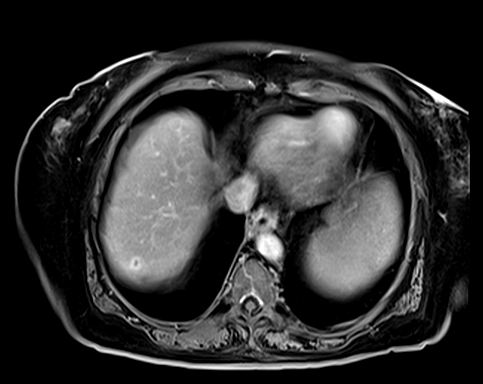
Hepatic MRI, fat-suppressed T1, delayed phase, seven axial slices through the liver from superior to inferior.
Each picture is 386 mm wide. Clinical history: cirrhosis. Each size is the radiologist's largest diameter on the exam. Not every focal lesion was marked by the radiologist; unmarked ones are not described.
Image 1: An observation of 12 mm in segment 7 remains hyperintense to the liver in the delayed phase without washout and has an enhancing capsule.
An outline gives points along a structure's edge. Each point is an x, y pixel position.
The outline of the observation in segment 7 runs through 133,257 135,257 140,264 140,266 134,270 130,267.
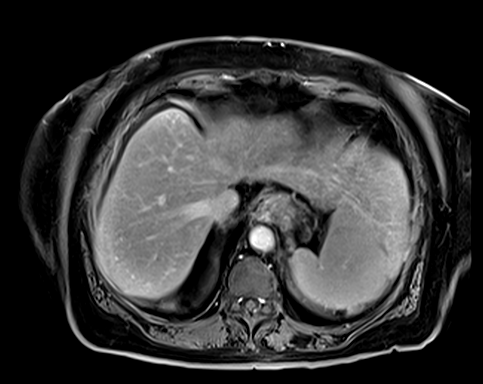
Image 2
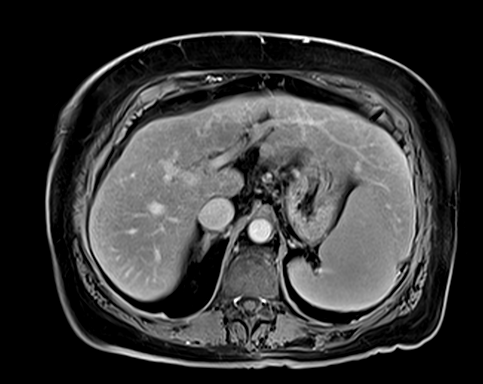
Image 3
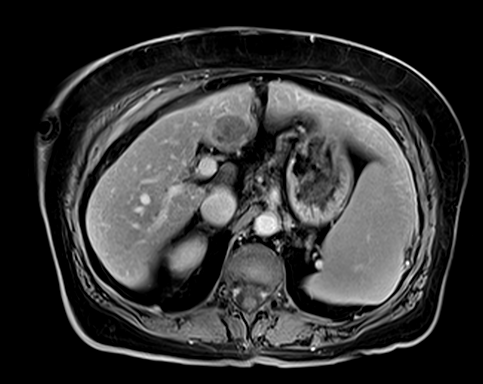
Image 4: A 44 mm segment 4 observation shows washout in the delayed phase. Outline of the observation in segment 4: 222,114 239,114 243,117 246,117 257,129 257,133 254,139 246,141 235,150 224,150 216,147 212,141 212,129 219,116.
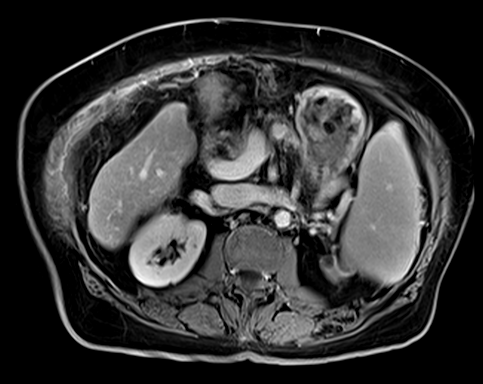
Image 5
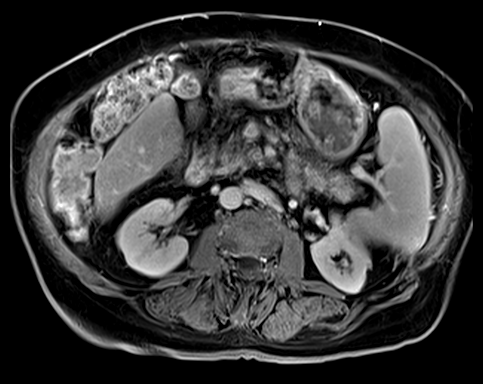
Image 6
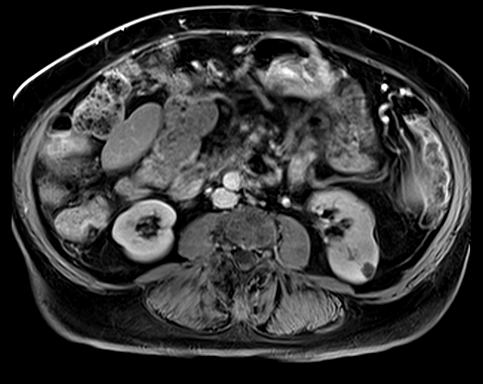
Image 7
Impression: Two lesions marked on this exam: 12 mm observation in segment 7, LR-4, presumed dysplastic nodule; 44 mm segment 4 observation, LR-5, HCC by imaging. Single tumor, early stage by the Barcelona criteria. The radiologist recorded moderate cirrhotic distortion and varices as a sign of portal hypertension.